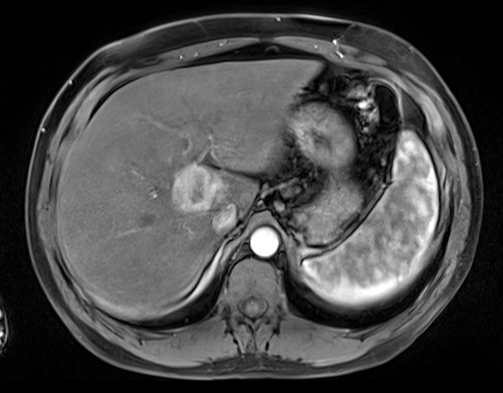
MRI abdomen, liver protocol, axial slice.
Fat-suppressed T1, arterial phase.
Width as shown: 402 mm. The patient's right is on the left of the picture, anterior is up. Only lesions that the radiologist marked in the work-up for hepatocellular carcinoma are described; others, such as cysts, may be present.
Observation of 70 mm in segment I. It shows arterial phase hyperenhancement.
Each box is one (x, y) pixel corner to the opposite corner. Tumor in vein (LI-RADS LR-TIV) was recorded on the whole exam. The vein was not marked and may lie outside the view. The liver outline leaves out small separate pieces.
The liver lies within (64, 63) to (316, 306).